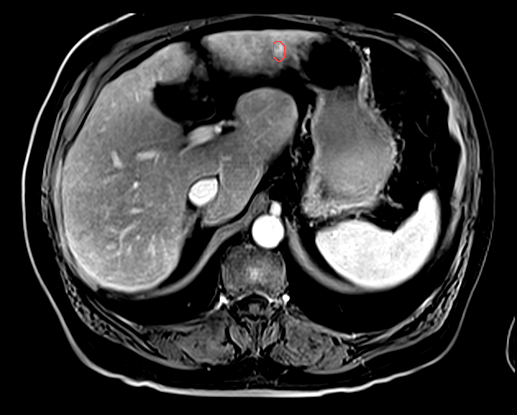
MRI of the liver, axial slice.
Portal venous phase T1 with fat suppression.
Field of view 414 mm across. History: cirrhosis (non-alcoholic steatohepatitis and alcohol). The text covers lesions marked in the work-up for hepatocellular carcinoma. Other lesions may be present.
12 mm lesion in segment 3. It is brighter than the liver in the portal venous phase and shows no capsule. Washout in the portal venous phase was recorded for this lesion but is not obvious on this image.
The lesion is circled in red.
Reading of the full exam: LR-5, definitely HCC. Diagnosed as hepatocellular carcinoma on imaging.